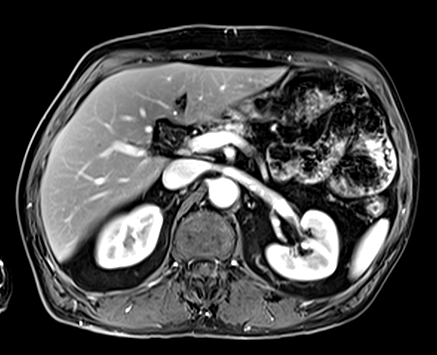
MRI abdomen, liver protocol, axial slice.
Portal venous phase T1 with fat suppression.
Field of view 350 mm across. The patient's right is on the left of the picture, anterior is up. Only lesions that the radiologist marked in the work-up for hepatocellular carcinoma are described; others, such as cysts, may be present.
Summary: This patient had no HCC. Chronic liver disease without cirrhosis.
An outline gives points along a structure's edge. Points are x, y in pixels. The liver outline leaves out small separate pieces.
Liver outline: 172,65 192,65 199,66 201,68 236,69 238,71 282,71 273,80 238,96 204,119 193,120 190,122 185,120 179,122 165,113 155,116 148,126 145,145 136,144 123,139 119,139 110,145 106,150 113,154 127,155 129,157 139,157 142,155 145,158 160,158 163,161 162,166 154,178 140,191 117,203 97,217 82,234 76,247 61,259 50,237 46,220 44,218 43,206 43,188 49,170 50,157 60,137 102,84 125,72 149,71 151,69 166,68.